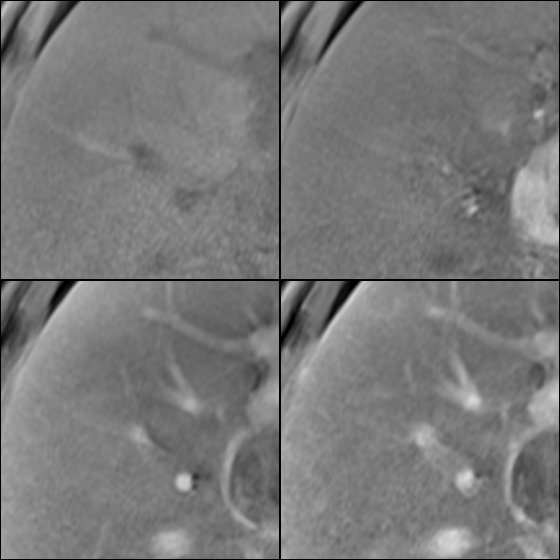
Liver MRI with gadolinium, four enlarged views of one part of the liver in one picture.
Top row, left to right: pre-contrast T1; arterial phase. Bottom row: portal venous phase; delayed phase.
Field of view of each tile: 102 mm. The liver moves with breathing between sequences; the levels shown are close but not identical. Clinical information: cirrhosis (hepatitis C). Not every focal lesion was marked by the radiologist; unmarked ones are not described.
FINDINGS: There is a 22 mm segment VIII observation. It is about isointense to the liver on pre-contrast T1. It is not visible in the arterial phase, in the portal venous phase or in the delayed phase.
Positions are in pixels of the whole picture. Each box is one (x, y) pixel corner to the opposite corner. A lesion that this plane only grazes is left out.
On the pre-contrast T1 tile, the observation lies within (88, 103) to (126, 147).
Impression: 22 mm segment VIII observation. LR-3 (intermediate probability of malignancy). Biopsy: dysplastic nodule.